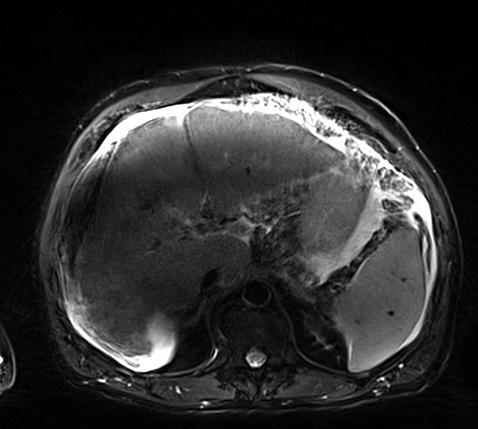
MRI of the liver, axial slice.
T2 fat-sat.
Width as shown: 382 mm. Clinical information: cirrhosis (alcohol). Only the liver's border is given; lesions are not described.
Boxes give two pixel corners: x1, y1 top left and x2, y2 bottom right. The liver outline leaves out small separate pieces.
The liver lies within x1=84 y1=109 x2=333 y2=349.